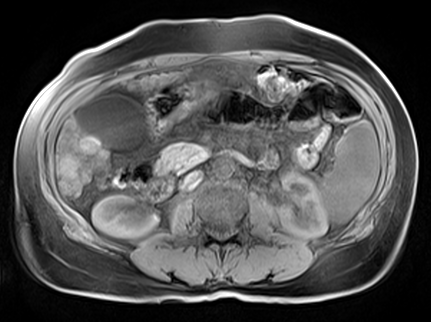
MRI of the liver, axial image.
Pre-contrast T1 with fat suppression.
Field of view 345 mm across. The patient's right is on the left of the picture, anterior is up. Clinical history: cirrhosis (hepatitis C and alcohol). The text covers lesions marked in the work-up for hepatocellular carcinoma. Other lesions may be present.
- Findings: A nodule of 21 mm in segment 6 is seen. It has high signal on pre-contrast T1. 18 mm segment 6 nodule. It has high signal on pre-contrast T1.
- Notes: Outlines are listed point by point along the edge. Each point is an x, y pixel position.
- Position: Outline of the 21 mm nodule in segment 6: 66,156 73,156 80,164 76,178 67,178 63,175 60,169 60,163. The outline of the 18 mm nodule in segment 6 runs through 87,136 93,137 100,143 99,149 92,154 87,154 84,152 80,143 81,140.
- Impression: Whole exam. The 21 mm nodule in segment 6: LR-5, HCC by imaging. The 18 mm nodule in segment 6: LR-5, HCC by imaging.